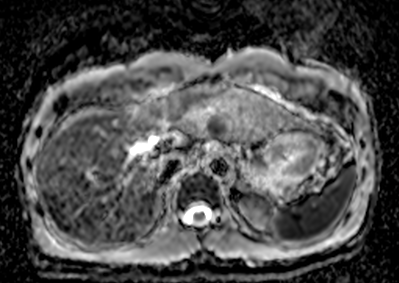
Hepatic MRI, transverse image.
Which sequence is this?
ADC map.
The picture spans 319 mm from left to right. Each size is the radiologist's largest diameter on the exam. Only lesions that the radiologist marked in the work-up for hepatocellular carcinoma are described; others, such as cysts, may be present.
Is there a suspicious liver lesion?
An 18 mm nodule in segment 3 is seen. It is dark on the ADC map.
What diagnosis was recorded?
On the whole exam it was read as LR-5 (definitely HCC). Biopsy: moderately differentiated hepatocellular carcinoma.